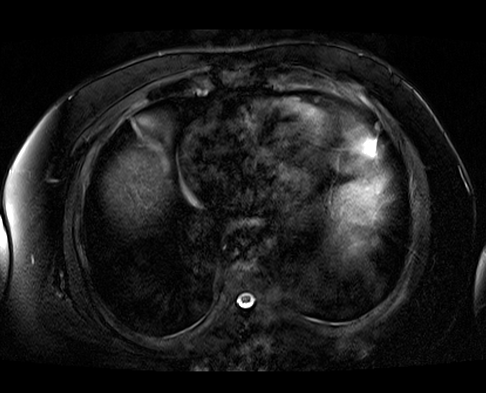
Hepatic MRI, transverse image.
T2 fat-sat.
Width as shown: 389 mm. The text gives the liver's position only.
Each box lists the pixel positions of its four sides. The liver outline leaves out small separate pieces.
Bounding box of the liver: left=114, top=145, right=162, bottom=228.